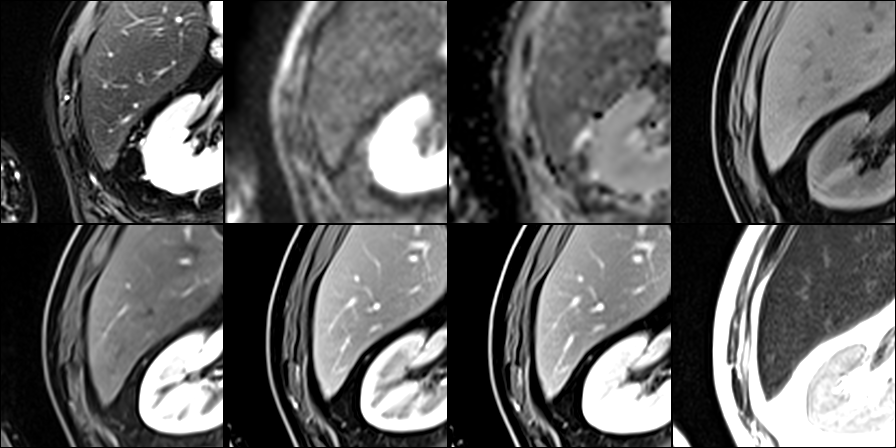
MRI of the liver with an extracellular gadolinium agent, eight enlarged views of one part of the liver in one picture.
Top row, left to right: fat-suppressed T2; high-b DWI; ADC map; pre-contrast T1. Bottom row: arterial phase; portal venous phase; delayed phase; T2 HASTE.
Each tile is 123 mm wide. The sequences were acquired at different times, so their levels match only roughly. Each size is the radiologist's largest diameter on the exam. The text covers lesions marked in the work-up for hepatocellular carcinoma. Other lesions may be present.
Summary: This patient had no HCC. No cirrhosis was recorded.